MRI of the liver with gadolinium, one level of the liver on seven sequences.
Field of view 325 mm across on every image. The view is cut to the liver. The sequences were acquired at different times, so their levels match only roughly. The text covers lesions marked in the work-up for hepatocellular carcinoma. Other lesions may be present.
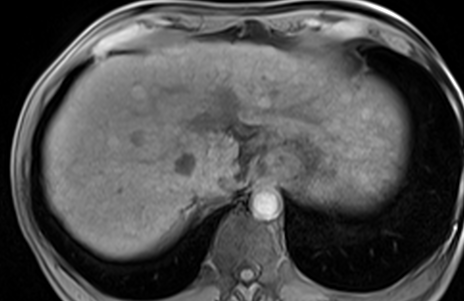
(1/7) Fat-suppressed T1 before contrast. A 17 mm nodule in segment 1 is visible on pre-contrast T1.
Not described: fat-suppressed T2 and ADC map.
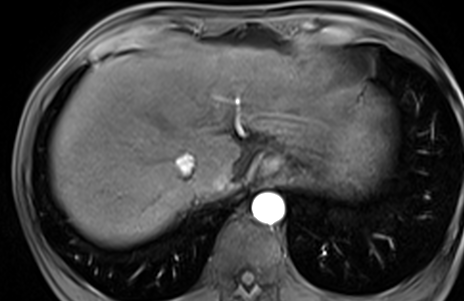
(2/7) T1 fat-sat after contrast, arterial phase. The nodule in segment 1 shows arterial phase hyperenhancement.
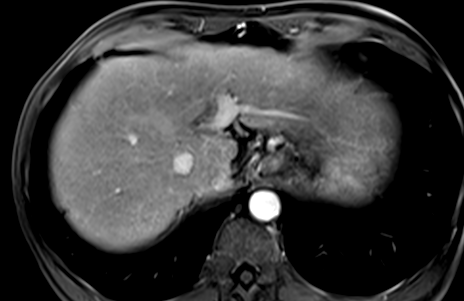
(3/7) T1 fat-sat after contrast, portal venous phase. The nodule in segment 1 remains hyperintense to the liver in the portal venous phase without washout.
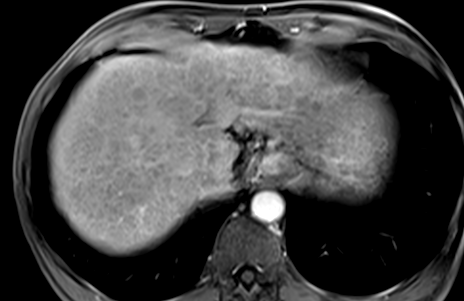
(4/7) Fat-suppressed T1, delayed phase. The nodule in segment 1 is about isointense to the liver in the delayed phase and is bordered by an enhancing capsule.
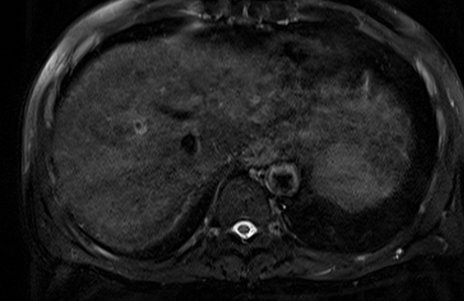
(5/7) Fat-suppressed T2.
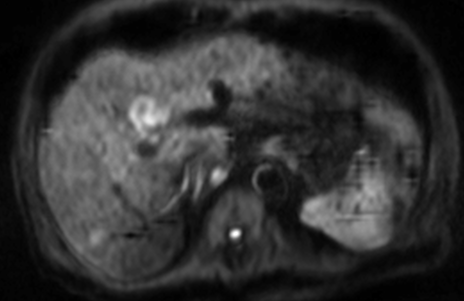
(6/7) DWI at high b-value (b = 600). The nodule in segment 1 is brighter than the liver on high b-value diffusion.
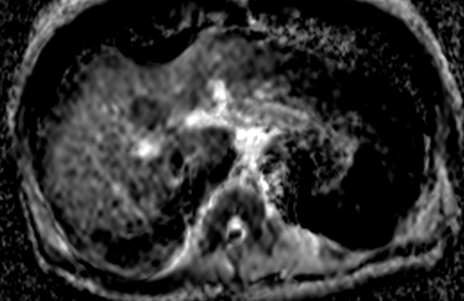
(7/7) Apparent diffusion coefficient map.
- Findings: The radiologist also recorded washout in the delayed phase, which is at most subtle on these images.
- Impression: Nodule of 17 mm in segment 1. Major LI-RADS features recorded: arterial phase hyperenhancement, washout and an enhancing capsule. LR-5, definitely HCC. HCC by imaging criteria. A further 15 mm segment 7 nodule is also in view (LR-5, HCC by imaging).